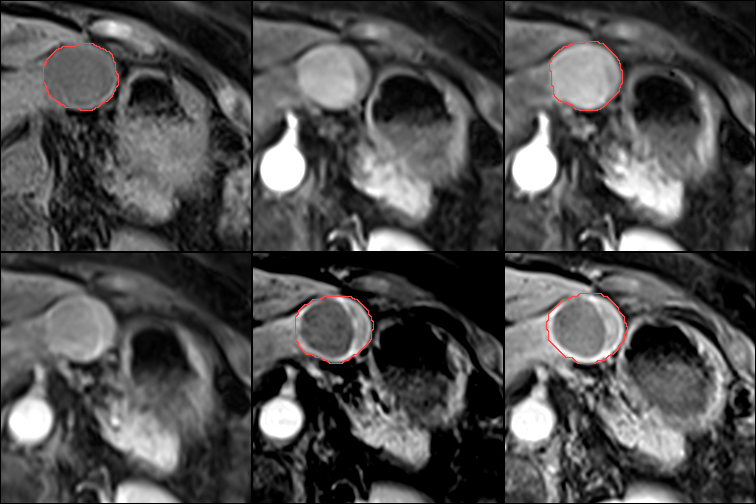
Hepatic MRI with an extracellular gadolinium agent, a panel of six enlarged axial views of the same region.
Tiles from left to right. Upper row: pre-contrast T1; arterial phase, first of three in one breath-hold; arterial phase, second of three in one breath-hold. Lower row: arterial phase, third of three in one breath-hold; portal venous phase; delayed phase.
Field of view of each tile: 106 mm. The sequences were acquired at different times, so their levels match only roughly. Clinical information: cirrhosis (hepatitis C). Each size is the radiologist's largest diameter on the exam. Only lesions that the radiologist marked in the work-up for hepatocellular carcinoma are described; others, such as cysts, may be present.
Description: There is an observation of 3.2 cm in the liver. It is darker than the liver on pre-contrast T1. It is hyperenhancing in the arterial phase. It washes out in the portal venous phase and has an enhancing capsule. It shows washout in the delayed phase.
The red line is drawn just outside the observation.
Impression: Observation of 3.2 cm in the liver. Major LI-RADS features recorded: arterial phase hyperenhancement, washout and an enhancing capsule. Also recorded: fat in the lesion and necrosis. LI-RADS category LR-5 (definitely HCC). Biopsy showed moderately differentiated hepatocellular carcinoma.